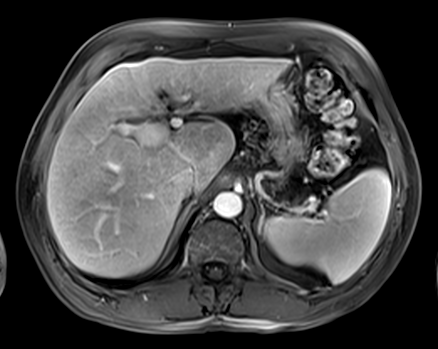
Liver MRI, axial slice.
Portal venous phase T1 with fat suppression.
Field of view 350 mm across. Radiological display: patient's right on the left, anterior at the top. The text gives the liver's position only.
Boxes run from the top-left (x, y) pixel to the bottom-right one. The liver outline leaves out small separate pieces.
The liver lies within (50, 59) to (289, 274).